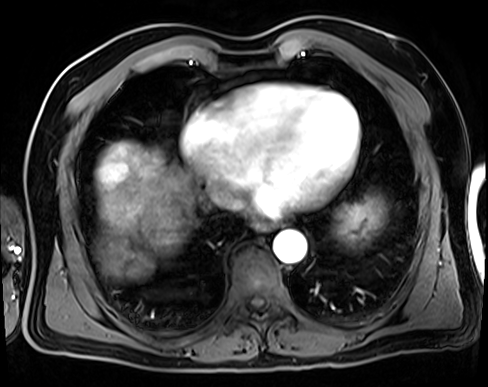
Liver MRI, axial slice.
Arterial phase T1 with fat suppression.
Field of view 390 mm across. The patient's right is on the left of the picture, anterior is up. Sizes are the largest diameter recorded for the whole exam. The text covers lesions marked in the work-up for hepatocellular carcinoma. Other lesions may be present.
Reading: 70 mm lesion in segment 8. It is hyperenhancing in the arterial phase. This slice passes off its center.
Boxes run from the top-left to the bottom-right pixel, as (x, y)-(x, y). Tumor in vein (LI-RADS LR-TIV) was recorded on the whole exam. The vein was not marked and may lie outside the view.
The lesion lies within (98, 145)-(155, 194).
IMPRESSION: Recorded as hepatocellular carcinoma.